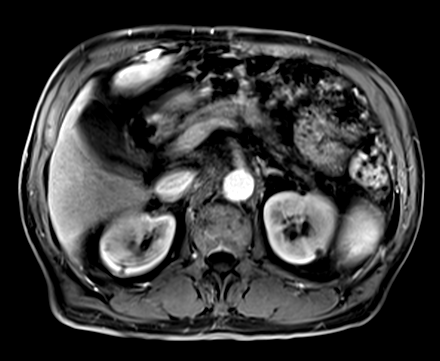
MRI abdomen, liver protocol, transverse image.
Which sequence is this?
T1 fat-sat after contrast, portal venous phase.
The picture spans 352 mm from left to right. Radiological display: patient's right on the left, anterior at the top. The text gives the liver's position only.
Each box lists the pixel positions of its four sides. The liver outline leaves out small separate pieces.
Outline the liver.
Bounding box of the liver: left=49, top=69, right=151, bottom=264. A separate part of the liver in this plane: left=120, top=44, right=192, bottom=101.